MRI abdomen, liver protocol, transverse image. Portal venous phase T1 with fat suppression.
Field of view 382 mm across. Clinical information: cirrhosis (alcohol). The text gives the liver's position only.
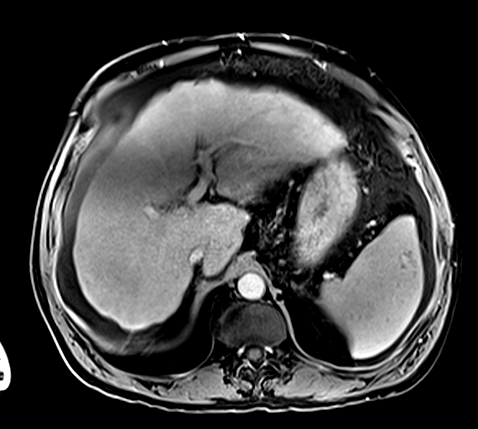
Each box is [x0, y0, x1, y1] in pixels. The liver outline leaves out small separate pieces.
Bounding box of the liver: [77, 84, 342, 326].